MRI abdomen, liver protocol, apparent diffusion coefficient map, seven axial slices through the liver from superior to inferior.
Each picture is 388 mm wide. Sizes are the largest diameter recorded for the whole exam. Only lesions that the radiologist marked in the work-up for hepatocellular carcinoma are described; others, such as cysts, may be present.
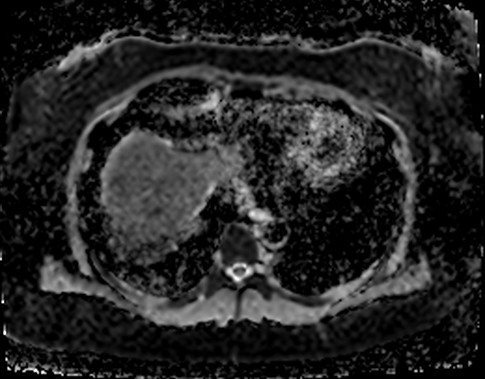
1.
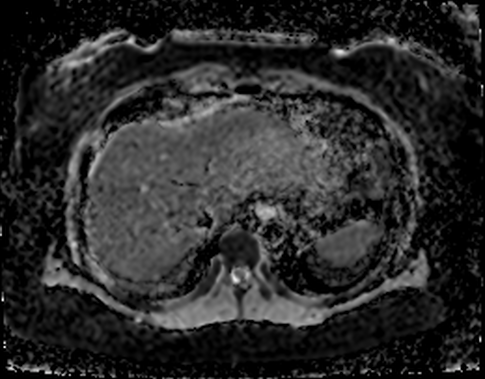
2.
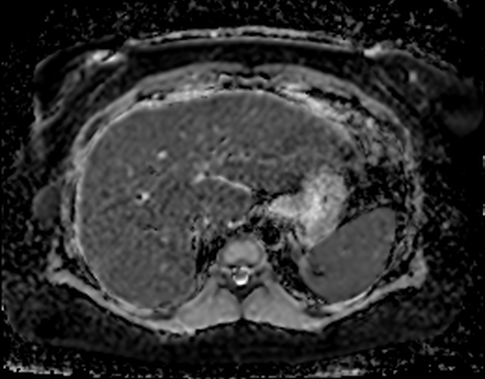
3.
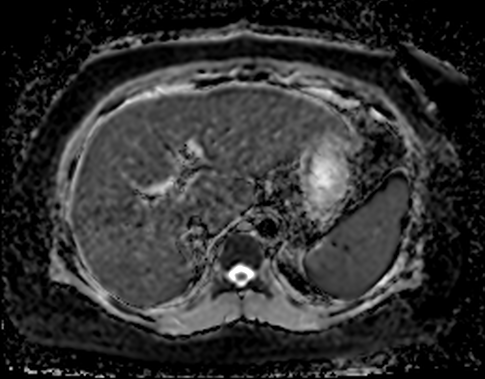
4.
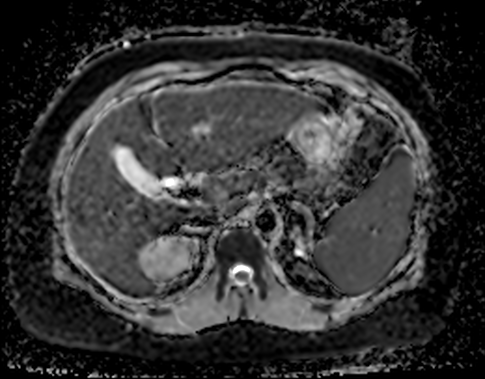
5.
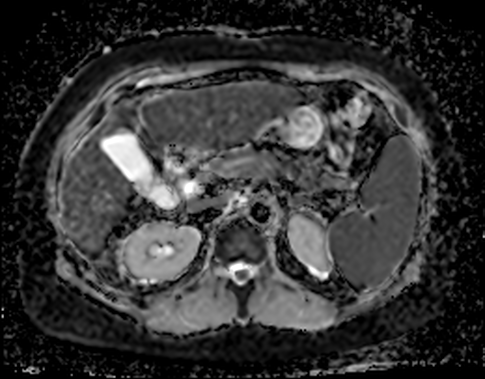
6.
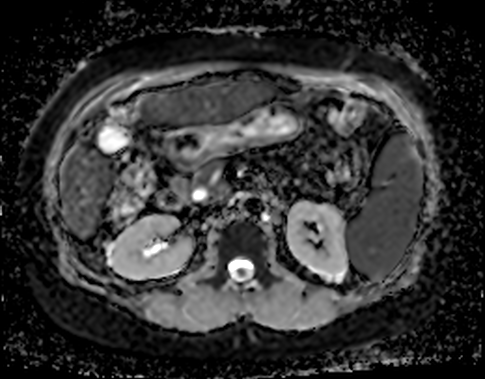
7.
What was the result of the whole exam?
This patient had no HCC. Background: cirrhosis.